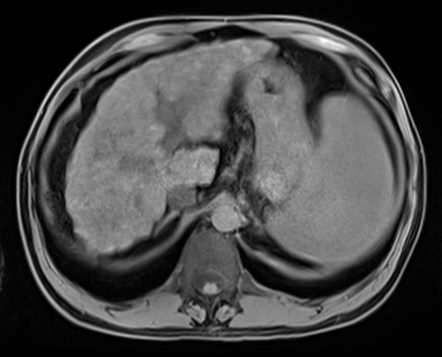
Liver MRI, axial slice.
Fat-suppressed T1 before contrast.
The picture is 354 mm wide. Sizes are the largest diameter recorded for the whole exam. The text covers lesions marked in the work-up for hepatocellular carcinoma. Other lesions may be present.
{"impression": "No hepatocellular carcinoma was diagnosed in this patient. Known cirrhosis."}